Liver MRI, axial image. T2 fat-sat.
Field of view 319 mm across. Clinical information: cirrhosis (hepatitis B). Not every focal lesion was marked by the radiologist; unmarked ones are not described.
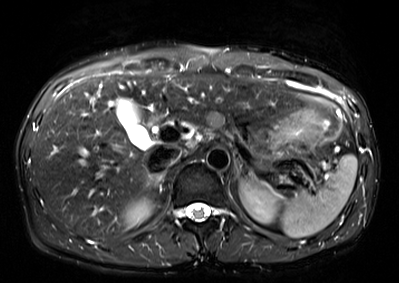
This image shows a nodule of 18 mm in segment III. It is hyperintense on T2. On the whole exam it was read as LI-RADS LR-5. Biopsy: moderately differentiated hepatocellular carcinoma.